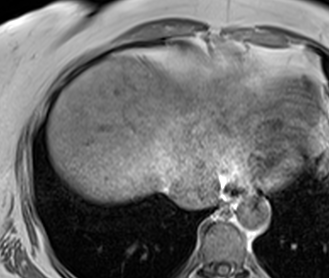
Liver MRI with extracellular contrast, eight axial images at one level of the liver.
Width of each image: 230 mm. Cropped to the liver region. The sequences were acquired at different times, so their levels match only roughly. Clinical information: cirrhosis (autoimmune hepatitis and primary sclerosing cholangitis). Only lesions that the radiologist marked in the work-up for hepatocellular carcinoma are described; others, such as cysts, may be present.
Image 1: T1 in-phase.
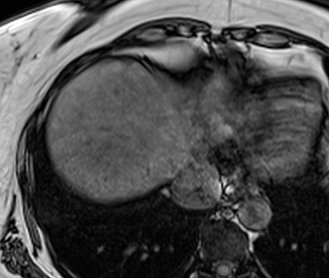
Image 2: T1 out-of-phase.
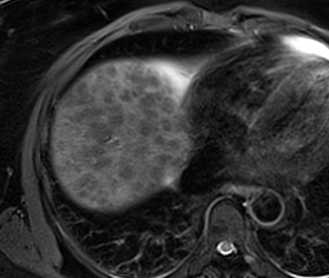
Image 3: Fat-suppressed T2.
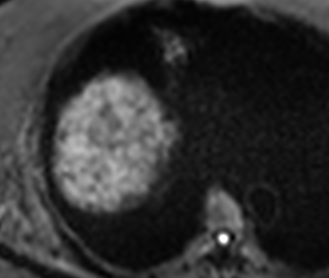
Image 4: DWI at high b-value (b = 800).
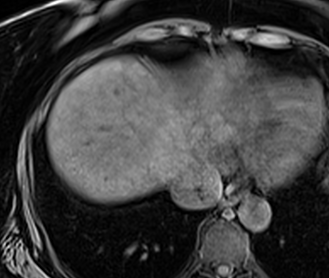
Image 5: Pre-contrast T1 with fat suppression.
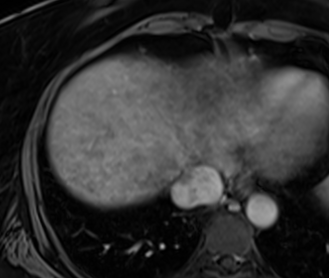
Image 6: T1 fat-sat, early after contrast.
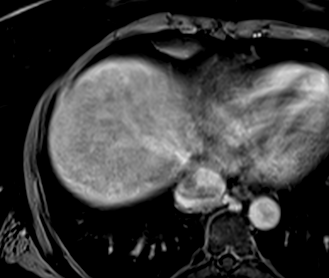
Image 7: T1 fat-sat after contrast, portal venous phase.
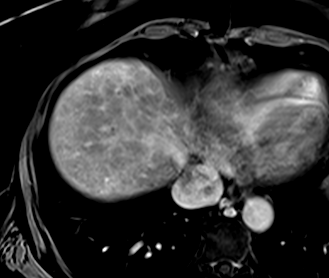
Image 8: Delayed phase T1 with fat suppression.
Summary: No HCC was found on this exam.